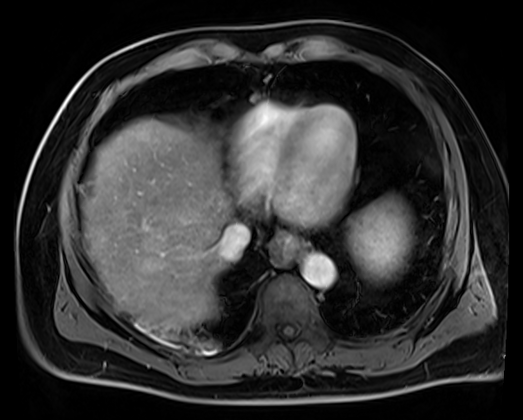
Liver MRI, axial slice.
T1 fat-sat after contrast, arterial phase.
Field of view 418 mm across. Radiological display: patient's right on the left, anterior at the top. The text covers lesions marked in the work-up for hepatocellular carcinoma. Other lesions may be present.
Description: This image shows a lesion of 26 mm in segment VIII. It is brighter than the liver in the arterial phase.
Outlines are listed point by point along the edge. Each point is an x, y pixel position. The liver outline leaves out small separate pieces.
IMPRESSION: With all sequences, the radiologist's category is LI-RADS category LR-3 (intermediate probability of malignancy). Recorded as a presumed dysplastic nodule; not diagnosed as HCC.
The liver's border passes through 148,121 170,123 187,129 193,133 206,148 211,160 212,177 217,200 219,202 219,218 212,233 203,245 203,252 208,261 205,278 207,304 202,315 191,320 155,317 145,313 128,299 124,298 105,273 96,252 91,234 88,208 98,160 115,138 126,129 141,122.